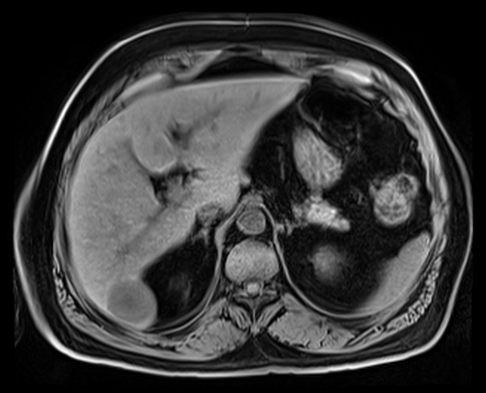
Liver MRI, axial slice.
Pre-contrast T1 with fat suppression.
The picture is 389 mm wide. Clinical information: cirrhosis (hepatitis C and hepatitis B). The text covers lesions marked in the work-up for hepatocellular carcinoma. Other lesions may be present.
{"findings": "This image shows a lesion of 50 mm in segments VI and VII. It is hypointense on pre-contrast T1.",
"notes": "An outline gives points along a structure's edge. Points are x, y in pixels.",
"position": "Outline of the lesion: 123,280 137,280 147,288 153,297 154,318 147,324 132,324 128,321 114,318 108,312 106,308 108,288 113,283 121,282."}